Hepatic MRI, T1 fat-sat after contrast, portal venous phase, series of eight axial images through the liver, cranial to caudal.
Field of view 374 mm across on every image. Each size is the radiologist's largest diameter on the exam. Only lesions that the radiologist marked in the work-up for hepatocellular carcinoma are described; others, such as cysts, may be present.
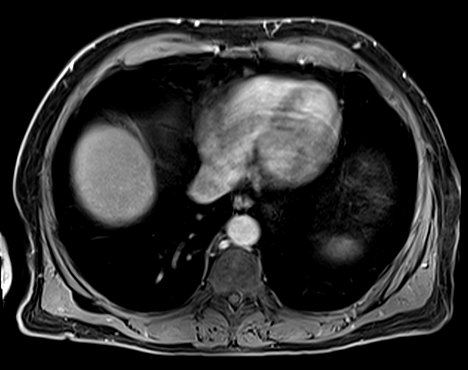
1.
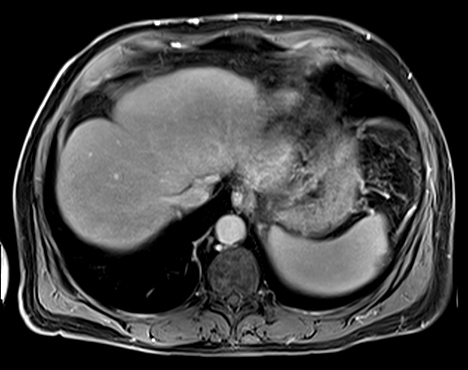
2.
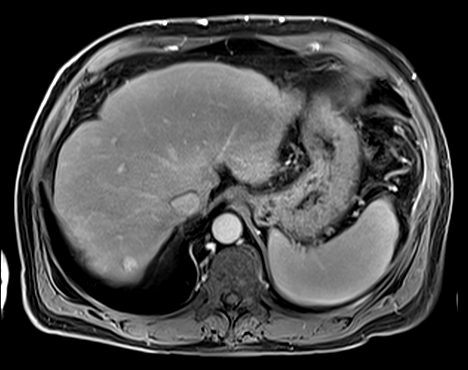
3. A nodule of 12 mm in segment 8 shows no washout in the portal venous phase and has no enhancing capsule. A 15 mm nodule in segment 7 remains hyperintense to the liver in the portal venous phase without washout and shows no capsule.
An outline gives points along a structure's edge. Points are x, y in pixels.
Outline of the nodule in segment 8: 92,136 96,136 99,139 96,145 92,144. Outline of the nodule in segment 7: 126,258 135,258 138,261 138,268 136,272 131,275 127,274 123,267 123,259.
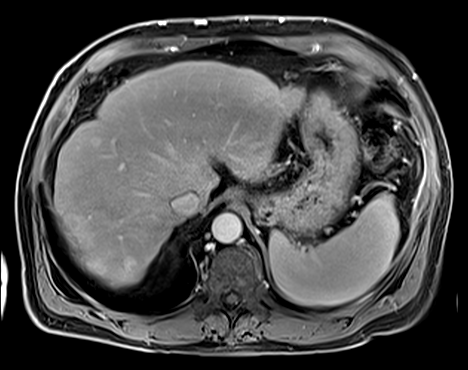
4. The nodule in segment 8 is seen again. The outline of the nodule in segment 8 runs through 95,137 101,139 101,144 93,145 92,138. The nodule in segment 7 is seen again. The outline of the nodule in segment 7 runs through 126,256 130,256 135,259 137,264 134,271 127,270 124,267 124,260.
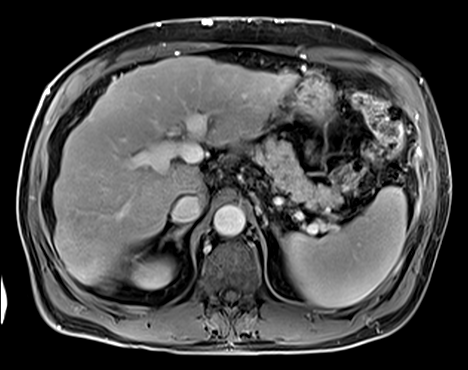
5.
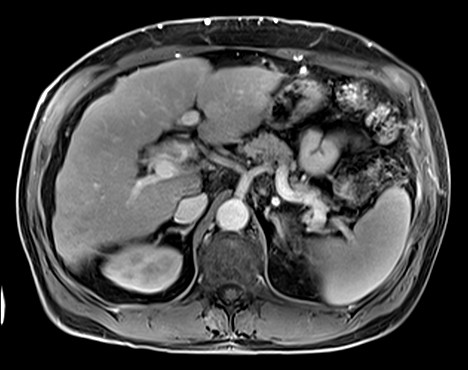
6. A 16 mm nodule in segment 3 shows no washout in the portal venous phase and shows no capsule. The outline of the nodule in segment 3 runs through 209,102 217,102 221,108 222,112 216,119 207,117 204,114 204,108.
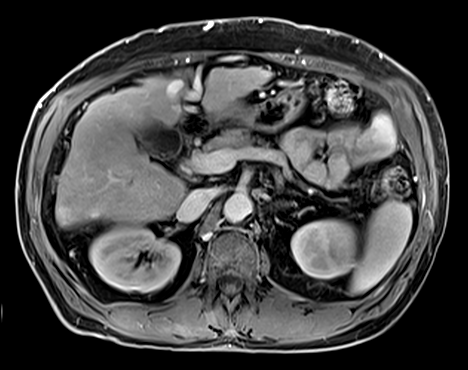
7. A nodule of 10 mm in segment 6 remains hyperintense to the liver in the portal venous phase without washout and has no enhancing capsule. The outline of the nodule in segment 6 runs through 92,212 98,212 99,215 96,218 92,218 90,216.
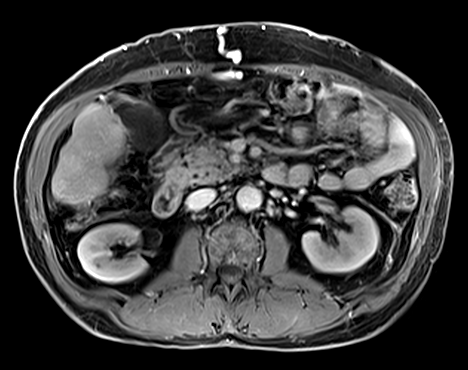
8.
Conclusion: Marked on the whole exam (four): 15 mm segment 7 nodule, LR-2, hemangioma; nodule of 12 mm in segment 8, LR-2, hemangioma; nodule of 16 mm in segment 3, LR-4, biopsy-proven HCC; 10 mm nodule in segment 6, LR-2, hemangioma. Recorded pattern: single tumor; Barcelona criteria: very early stage. The liver is cirrhotic. Background liver as recorded for the exam: moderate cirrhotic distortion.